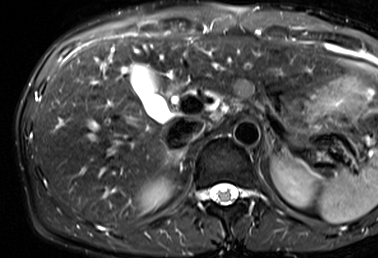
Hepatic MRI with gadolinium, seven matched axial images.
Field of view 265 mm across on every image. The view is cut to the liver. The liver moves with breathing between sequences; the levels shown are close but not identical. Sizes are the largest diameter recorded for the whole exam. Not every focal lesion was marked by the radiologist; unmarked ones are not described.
Image 1: T2 fat-sat. An 18 mm segment 3 observation is brighter than the liver on T2.
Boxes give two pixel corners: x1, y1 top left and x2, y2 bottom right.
The observation lies within x1=233 y1=78 x2=254 y2=96.
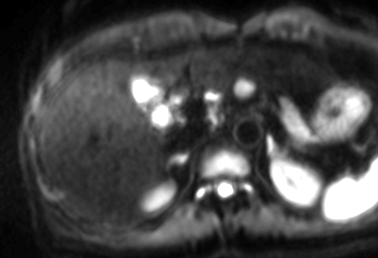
Image 2: Diffusion-weighted, high b-value, b600. The observation is markedly hyperintense on high b-value diffusion. Position of the observation: x1=234 y1=80 x2=254 y2=97.
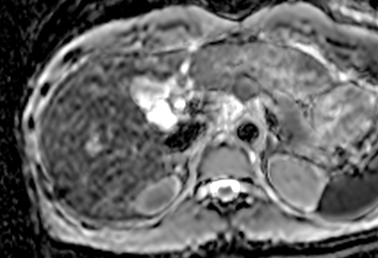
Image 3: Apparent diffusion coefficient map. The observation is visible on the ADC map. Position of the observation: x1=234 y1=76 x2=258 y2=97.
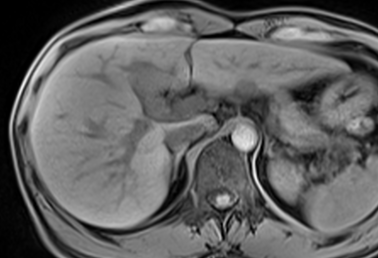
Image 4: Unenhanced T1 fat-sat. The observation is darker than the liver on pre-contrast T1. Position of the observation: x1=235 y1=81 x2=256 y2=97.
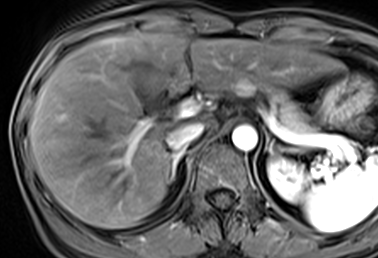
Image 5: Fat-suppressed T1, arterial phase. The observation enhances more than the liver in the arterial phase. The observation lies within x1=235 y1=79 x2=256 y2=97.
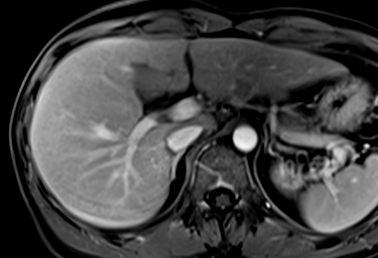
Image 6: T1 fat-sat after contrast, portal venous phase. The observation is darker than the liver in the portal venous phase (washout). Bounding box of the observation: x1=231 y1=77 x2=252 y2=100.
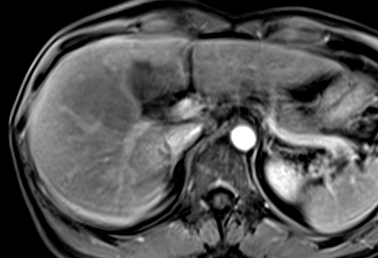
Image 7: T1 fat-sat after contrast, delayed phase. The observation washes out in the delayed phase. Position of the observation: x1=228 y1=77 x2=248 y2=95.
The radiologist also recorded an enhancing capsule. Major LI-RADS features recorded: arterial phase hyperenhancement, washout and an enhancing capsule. LR-5, definitely HCC. Biopsy: moderately differentiated hepatocellular carcinoma.